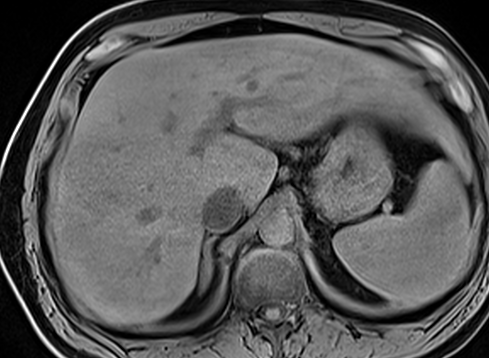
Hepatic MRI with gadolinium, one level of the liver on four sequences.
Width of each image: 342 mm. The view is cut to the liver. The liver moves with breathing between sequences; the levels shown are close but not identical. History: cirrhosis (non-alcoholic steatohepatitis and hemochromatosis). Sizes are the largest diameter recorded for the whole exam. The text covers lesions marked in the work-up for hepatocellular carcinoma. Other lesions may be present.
Image 1: Unenhanced T1 fat-sat.
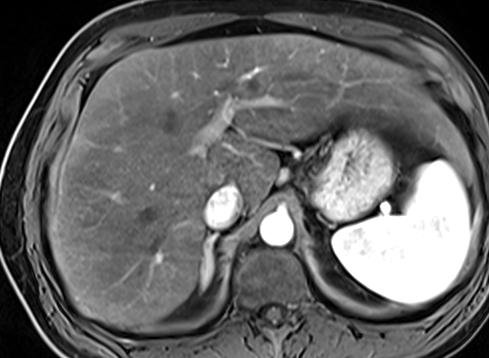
Image 2: Arterial phase T1 with fat suppression.
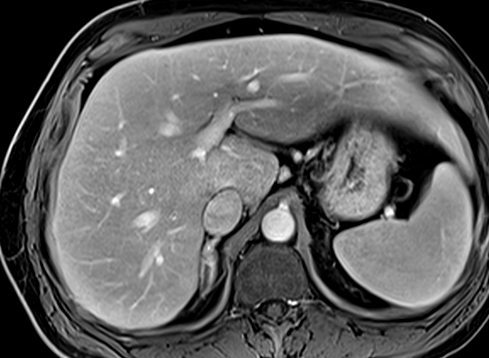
Image 3: Fat-suppressed T1, portal venous phase.
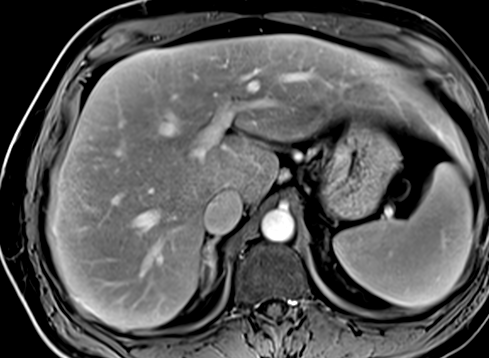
Image 4: Fat-suppressed T1, delayed phase.
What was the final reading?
No HCC was found on this exam.